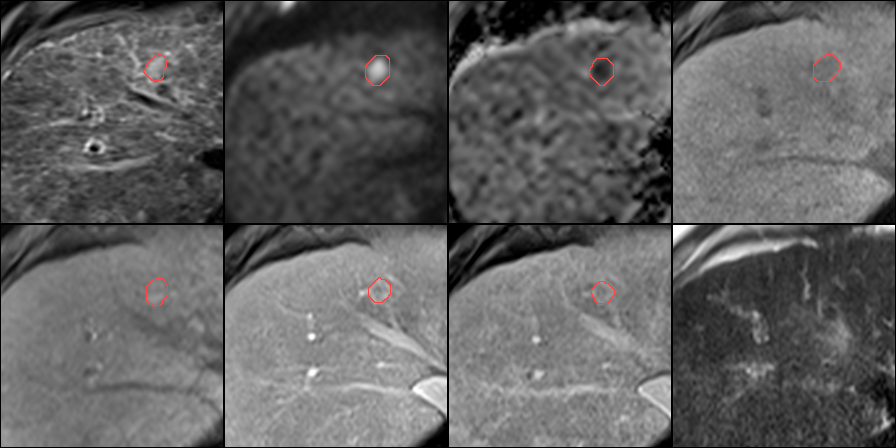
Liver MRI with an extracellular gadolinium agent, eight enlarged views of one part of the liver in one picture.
Tiles from left to right. Upper row: fat-suppressed T2; high-b DWI; ADC map; pre-contrast T1. Lower row: arterial phase; portal venous phase; delayed phase; T2 HASTE.
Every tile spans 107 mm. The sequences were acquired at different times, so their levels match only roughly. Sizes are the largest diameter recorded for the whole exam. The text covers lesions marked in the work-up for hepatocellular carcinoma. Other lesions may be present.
- Findings: This image shows a nodule of 12 mm in segment 4. It has high signal on T2. It has high signal on high b-value diffusion. It has a lower ADC than the liver. It is hypointense on pre-contrast T1. It shows arterial phase hyperenhancement. It has nearly the same signal as the liver in the portal venous phase and is bordered by an enhancing capsule. It shows subtle washout in the delayed phase. It restricts diffusion: bright at high b-value and dark on the ADC map.
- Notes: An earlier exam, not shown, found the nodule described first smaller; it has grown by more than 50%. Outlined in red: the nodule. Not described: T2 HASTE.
- Impression: 12 mm nodule in segment 4. Major features: arterial phase hyperenhancement, washout, an enhancing capsule and threshold growth. LI-RADS LR-5. HCC by imaging criteria.